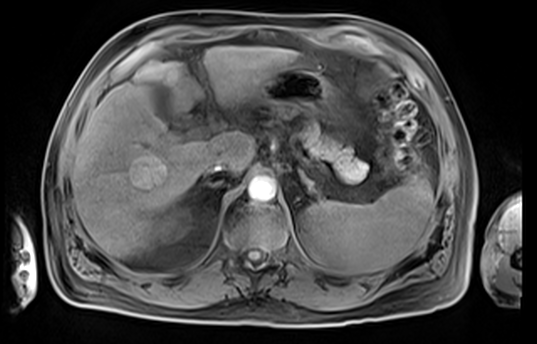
MRI of the liver, axial image.
Pre-contrast T1 with fat suppression.
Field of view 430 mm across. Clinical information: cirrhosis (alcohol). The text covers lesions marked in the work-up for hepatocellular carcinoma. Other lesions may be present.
FINDINGS: This image shows a lesion of 34 mm in segment V. It is hyperintense on pre-contrast T1.
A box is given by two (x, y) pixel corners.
The lesion lies within (129, 156)-(167, 189).
Conclusion: On the whole exam it was read as LI-RADS category LR-5 (definitely HCC). Biopsy: well differentiated hepatocellular carcinoma.